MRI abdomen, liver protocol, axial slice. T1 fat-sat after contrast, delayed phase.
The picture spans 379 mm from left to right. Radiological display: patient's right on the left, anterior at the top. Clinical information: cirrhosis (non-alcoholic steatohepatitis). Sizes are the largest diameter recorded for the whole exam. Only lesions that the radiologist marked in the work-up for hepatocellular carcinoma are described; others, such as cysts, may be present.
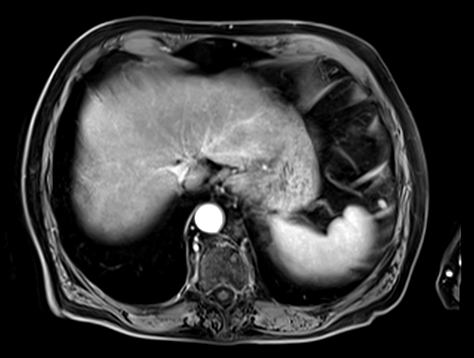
No HCC was found on this exam.